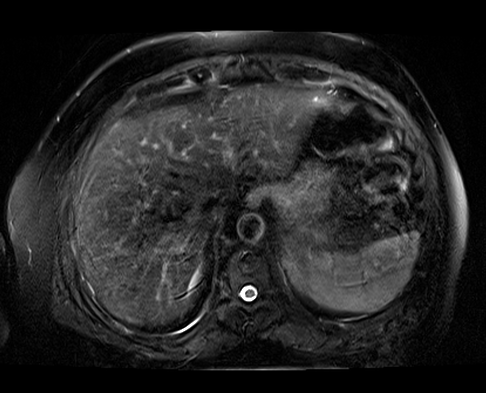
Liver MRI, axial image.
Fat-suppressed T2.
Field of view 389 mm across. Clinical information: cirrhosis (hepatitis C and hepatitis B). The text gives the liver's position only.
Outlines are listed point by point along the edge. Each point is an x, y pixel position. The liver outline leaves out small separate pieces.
Liver outline: 245,88 271,88 298,91 301,93 319,93 321,95 321,108 309,136 289,170 279,175 259,180 239,180 232,187 229,195 225,199 216,194 202,200 201,209 204,212 212,212 214,215 204,236 201,284 193,299 182,312 173,319 146,324 137,323 120,317 100,300 91,280 83,268 78,247 76,245 76,217 79,211 80,199 88,175 96,162 97,155 101,147 110,134 124,121 137,118 151,111 177,106 188,102 201,102 217,99.